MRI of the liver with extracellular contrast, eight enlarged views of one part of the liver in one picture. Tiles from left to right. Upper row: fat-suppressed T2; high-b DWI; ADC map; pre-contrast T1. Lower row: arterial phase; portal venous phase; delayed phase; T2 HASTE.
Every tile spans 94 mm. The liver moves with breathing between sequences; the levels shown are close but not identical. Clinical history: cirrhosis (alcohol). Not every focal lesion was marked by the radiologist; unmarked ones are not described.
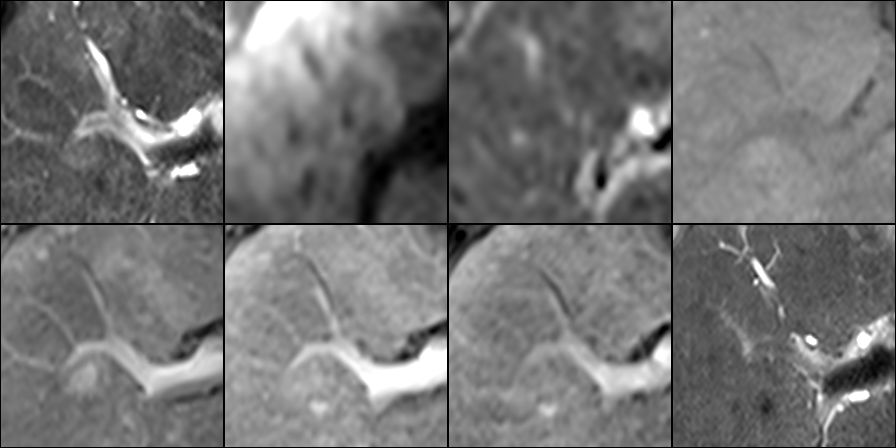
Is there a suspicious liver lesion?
A 14 mm segment V lesion is seen. It is mildly hyperintense on T2. It is brighter than the liver on pre-contrast T1. It enhances more than the liver in the arterial phase. It has nearly the same signal as the liver in the portal venous phase. It is about isointense to the liver in the delayed phase. It cannot be told from the liver on high b-value diffusion or on the ADC map. An enhancing capsule was recorded for this lesion. Washout was recorded for this lesion and is subtle at most on these views. No restricted diffusion is seen.
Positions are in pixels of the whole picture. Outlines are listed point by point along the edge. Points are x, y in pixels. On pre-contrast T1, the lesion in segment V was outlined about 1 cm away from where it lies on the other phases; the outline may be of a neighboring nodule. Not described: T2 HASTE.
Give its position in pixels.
Outline of the lesion on the arterial phase tile: 87,364 94,368 96,374 94,386 86,392 76,392 70,386 70,379 79,368. On the delayed phase tile, the outline of the lesion runs through 531,369 541,372 541,385 537,390 528,390 520,382 522,376.
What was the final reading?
14 mm segment V lesion. Major features: arterial phase hyperenhancement, washout and an enhancing capsule. LI-RADS category LR-5 (definitely HCC). HCC by imaging criteria.